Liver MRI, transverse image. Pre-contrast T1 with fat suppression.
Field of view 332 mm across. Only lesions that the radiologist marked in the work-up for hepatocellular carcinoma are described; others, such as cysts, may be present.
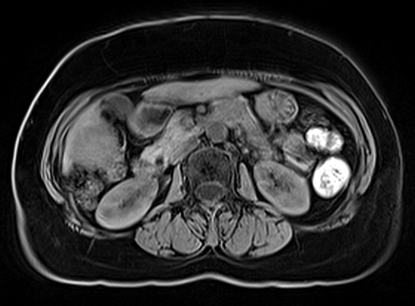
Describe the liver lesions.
A 47 mm lesion in segment 5 is seen. It is hypointense on pre-contrast T1.
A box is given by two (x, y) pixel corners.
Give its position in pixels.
The lesion lies within (71, 126)-(116, 163).
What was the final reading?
With all sequences, the radiologist's category is LI-RADS category LR-5 (definitely HCC). Biopsy: well differentiated hepatocellular carcinoma.